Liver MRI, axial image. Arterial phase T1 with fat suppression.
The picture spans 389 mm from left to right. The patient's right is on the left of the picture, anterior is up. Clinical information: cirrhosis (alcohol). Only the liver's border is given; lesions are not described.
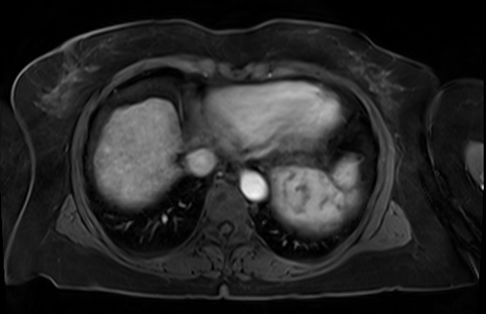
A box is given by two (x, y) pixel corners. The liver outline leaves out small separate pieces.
Bounding box of the liver: (96, 100)-(182, 201).